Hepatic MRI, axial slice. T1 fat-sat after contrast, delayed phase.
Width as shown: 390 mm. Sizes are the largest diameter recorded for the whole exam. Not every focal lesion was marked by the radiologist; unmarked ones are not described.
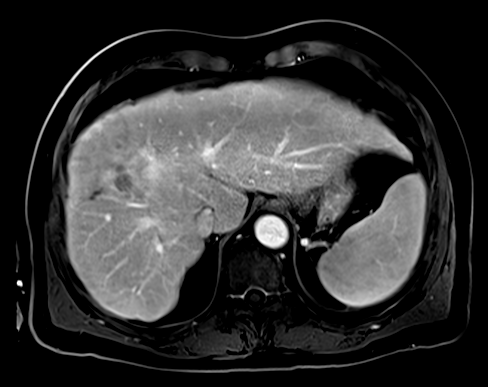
This image shows a 70 mm segment 8 lesion. It is partly darker than the liver in the delayed phase (subtle washout) and is bordered by an enhancing capsule. It is cut away from its widest part here.
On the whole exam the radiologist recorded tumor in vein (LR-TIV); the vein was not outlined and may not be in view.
Recorded diagnosis: HCC.